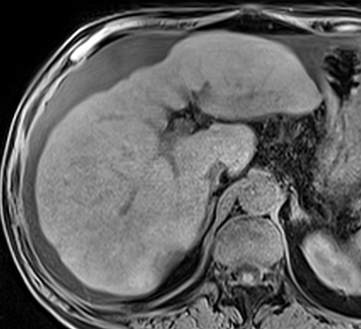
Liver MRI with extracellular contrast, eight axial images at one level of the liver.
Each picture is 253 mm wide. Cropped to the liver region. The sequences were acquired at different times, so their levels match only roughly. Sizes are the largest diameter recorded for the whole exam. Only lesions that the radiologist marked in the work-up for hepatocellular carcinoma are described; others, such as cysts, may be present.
Image 1: Fat-suppressed T1 before contrast.
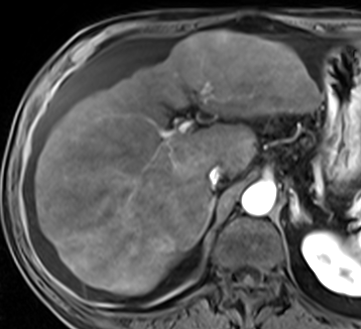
Image 2: Fat-suppressed T1, arterial phase.
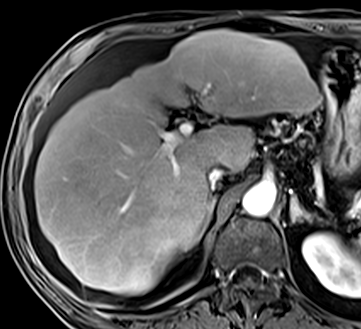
Image 3: T1 fat-sat after contrast, portal venous phase.
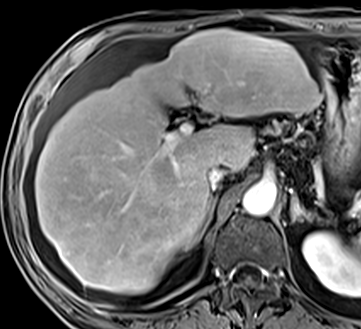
Image 4: T1 fat-sat after contrast, delayed phase.
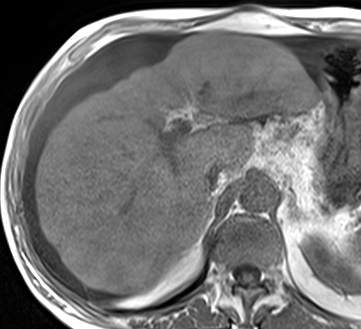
Image 5: T1 in-phase.
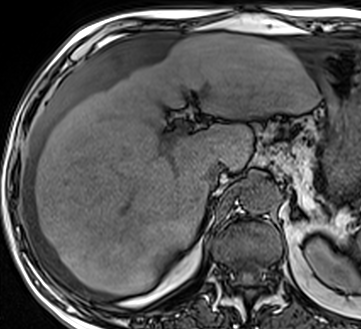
Image 6: Opposed-phase T1.
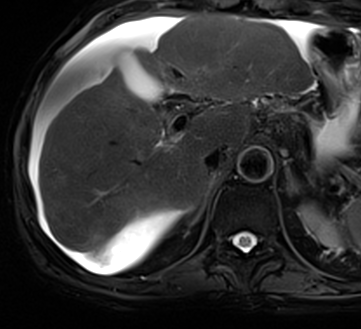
Image 7: T2 with fat suppression.
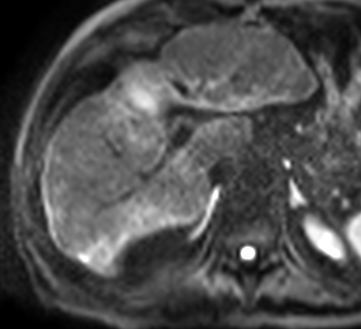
Image 8: DWI at high b-value (b = 800).
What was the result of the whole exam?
No hepatocellular carcinoma was diagnosed in this patient. The liver is cirrhotic.